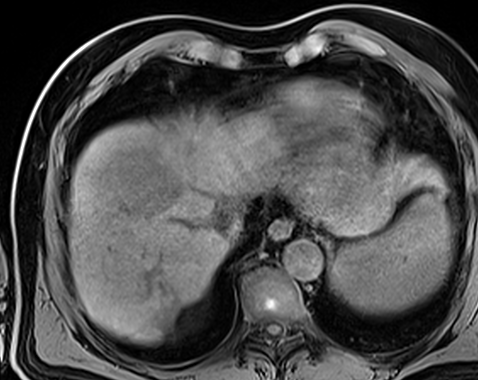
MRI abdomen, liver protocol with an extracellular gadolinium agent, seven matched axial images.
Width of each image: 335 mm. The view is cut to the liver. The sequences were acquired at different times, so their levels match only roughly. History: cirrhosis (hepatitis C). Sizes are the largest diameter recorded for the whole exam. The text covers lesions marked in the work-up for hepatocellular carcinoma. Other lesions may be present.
(1/7) Pre-contrast T1 with fat suppression. An observation of 7.0 cm in segment 8 has low signal on pre-contrast T1.
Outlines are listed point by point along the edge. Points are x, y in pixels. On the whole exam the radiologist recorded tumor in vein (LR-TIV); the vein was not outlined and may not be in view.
Outline of the observation: 136,148 154,150 161,163 175,172 181,183 179,197 173,205 158,214 135,215 119,209 102,194 94,181 96,169.
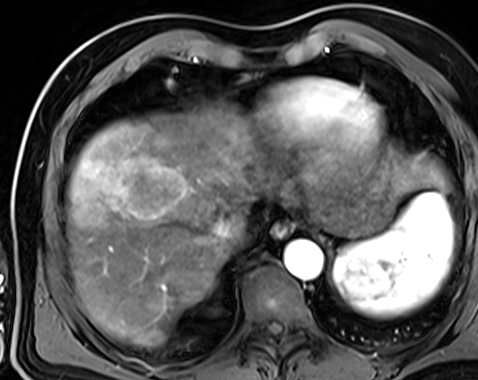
(2/7) T1 fat-sat after contrast, arterial phase. The observation is hyperenhancing in the arterial phase. Outline of the observation: 132,159 149,159 160,168 174,172 184,181 183,194 169,209 145,216 113,207 103,197 97,184 80,171 86,163 116,163.
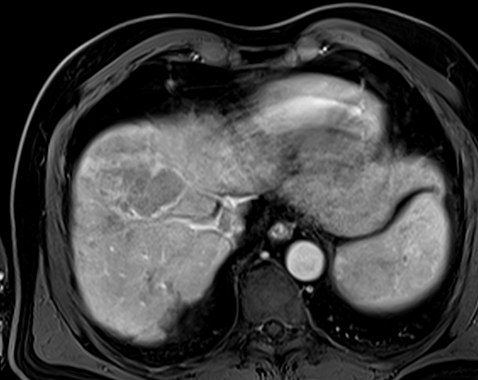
(3/7) Fat-suppressed T1, portal venous phase. The observation shows washout in the portal venous phase and is bordered by an enhancing capsule. The outline of the observation runs through 128,159 152,159 167,169 176,171 185,180 184,194 164,214 156,217 140,219 114,212 101,199 85,168 90,162 111,164.
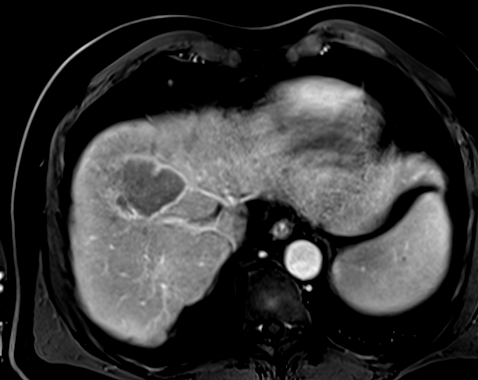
(4/7) Fat-suppressed T1, delayed phase. The observation shows washout in the delayed phase and is bordered by an enhancing capsule. The outline of the observation runs through 129,155 148,155 176,169 183,176 185,181 183,195 167,209 147,219 119,215 102,196 89,171 97,161 121,159.
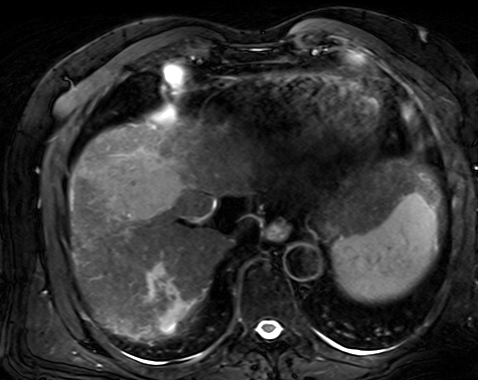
(5/7) T2 fat-sat. The observation is slightly brighter than the liver on T2. Outline of the observation: 138,150 156,155 174,172 179,184 176,199 167,209 144,216 115,211 109,205 103,188 83,173 85,164 114,164.
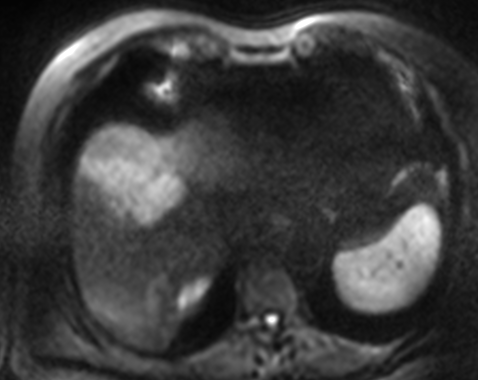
(6/7) Diffusion-weighted, high b-value, b800. The observation is brighter than the liver on high b-value diffusion. The outline of the observation runs through 145,149 155,149 168,166 174,166 185,183 183,200 155,224 141,224 129,212 109,209 100,187 81,170 87,159 131,161.
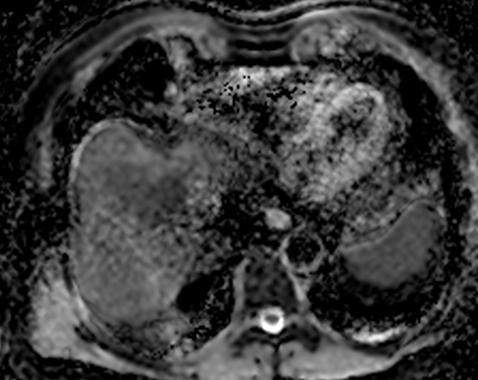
(7/7) ADC map. The observation is dark on the ADC map. Outline of the observation: 116,159 142,166 145,178 151,183 165,178 176,181 183,188 178,207 157,224 146,224 108,199 96,185 90,164.
FINDINGS: The lesion's high signal on diffusion with a low ADC indicates restricted diffusion.
IMPRESSION: 7.0 cm segment 8 observation. Further features on the exam: mosaic architecture, blood products in the lesion and necrosis. Recorded diagnosis: HCC.